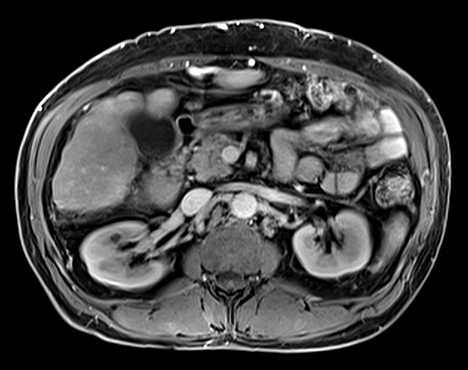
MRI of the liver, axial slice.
Fat-suppressed T1, portal venous phase.
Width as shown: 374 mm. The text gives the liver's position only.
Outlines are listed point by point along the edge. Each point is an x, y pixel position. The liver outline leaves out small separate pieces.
The liver's border passes through 160,91 169,91 172,95 172,104 163,113 157,114 148,110 133,110 123,116 126,133 135,150 135,166 126,178 126,193 128,197 118,202 96,206 94,208 86,208 84,206 76,206 74,208 71,206 62,206 57,200 56,179 65,160 65,151 74,142 77,131 83,121 106,100 115,99 127,93 150,97. A separate part of the liver in this plane: 256,71 260,74 259,76 239,85 235,85 233,83 222,83 218,80 223,75 227,74.